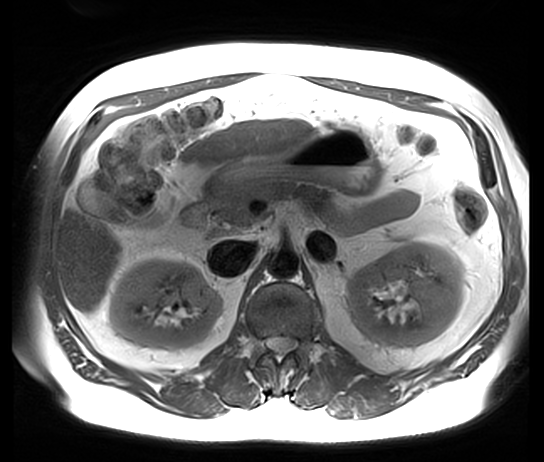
MRI abdomen, liver protocol, axial image.
T2 with incomplete fat suppression.
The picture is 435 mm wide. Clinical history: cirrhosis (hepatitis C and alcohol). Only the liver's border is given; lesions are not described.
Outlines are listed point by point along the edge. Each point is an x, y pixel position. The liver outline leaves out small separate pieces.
The outline of the liver runs through (67, 219) (72, 220) (89, 236) (108, 244) (112, 248) (110, 268) (103, 282) (102, 289) (98, 293) (98, 297) (89, 312) (83, 312) (71, 303) (71, 300) (67, 296) (66, 290) (62, 284) (62, 274) (59, 266) (59, 241) (61, 239) (64, 222). Another part of it: (257, 115) (298, 116) (305, 120) (305, 123) (290, 140) (272, 149) (240, 149) (226, 152) (224, 154) (209, 154) (207, 152) (192, 152) (190, 154) (185, 154) (183, 147) (196, 141) (215, 128) (228, 126) (237, 120).